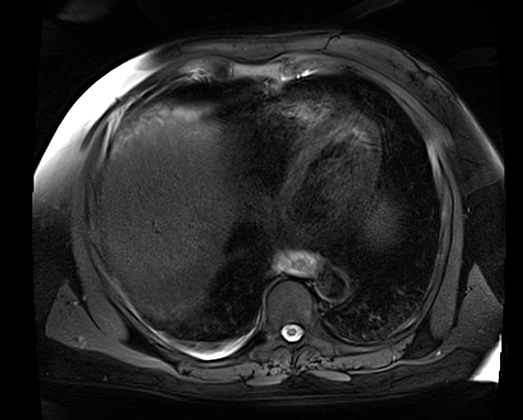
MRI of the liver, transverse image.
Fat-suppressed T2.
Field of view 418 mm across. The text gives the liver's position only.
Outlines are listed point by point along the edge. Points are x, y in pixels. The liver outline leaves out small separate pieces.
Liver outline: 166,115 175,115 192,119 200,124 209,125 217,133 222,146 223,162 225,164 226,179 228,181 228,198 226,200 225,207 225,220 223,222 219,247 217,249 217,255 211,272 193,296 178,305 154,304 136,293 128,285 122,275 107,240 107,198 113,168 119,150 124,142 140,127.